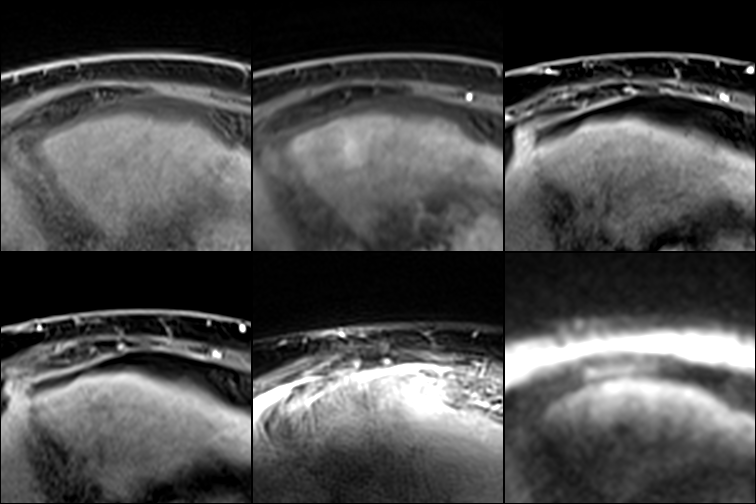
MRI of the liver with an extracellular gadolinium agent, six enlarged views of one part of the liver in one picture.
Tiles from left to right. Upper row: pre-contrast T1; arterial phase; portal venous phase. Lower row: delayed phase; fat-suppressed T2; high-b DWI.
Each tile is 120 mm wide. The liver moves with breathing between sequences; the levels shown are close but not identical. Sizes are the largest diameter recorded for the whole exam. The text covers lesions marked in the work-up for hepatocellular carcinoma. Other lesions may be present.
This image shows an observation of 18 mm in segment III. It shows arterial phase hyperenhancement. It has nearly the same signal as the liver in the portal venous phase. It shows washout in the delayed phase and has no enhancing capsule. It is hyperintense on high b-value diffusion. It is not visible on pre-contrast T1 or on T2. It is cut away from its widest part on these views.
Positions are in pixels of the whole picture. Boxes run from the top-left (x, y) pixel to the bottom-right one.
Position of the observation on the high-b DWI tile: (591, 389) to (624, 422). LI-RADS category LR-5 (definitely HCC). HCC by imaging criteria.